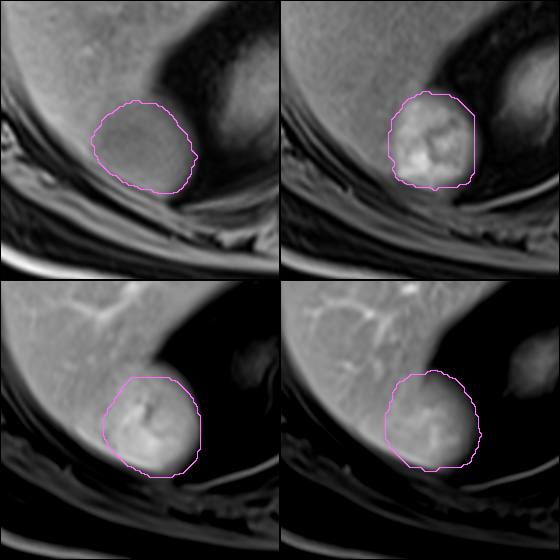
MRI of the liver with gadolinium, four enlarged views of one part of the liver in one picture.
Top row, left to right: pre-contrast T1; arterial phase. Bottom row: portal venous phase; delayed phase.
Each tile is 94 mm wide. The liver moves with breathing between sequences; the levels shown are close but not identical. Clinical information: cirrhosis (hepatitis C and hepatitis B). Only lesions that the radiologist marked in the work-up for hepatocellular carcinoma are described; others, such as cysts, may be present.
Description: This image shows a 50 mm lesion in segments VI and VII. It is darker than the liver on pre-contrast T1. It shows arterial phase hyperenhancement. It stays brighter than the liver in the portal venous phase (no washout). It is about isointense to the liver in the delayed phase. The radiologist also recorded an enhancing capsule. It is cut away from its widest part on these views.
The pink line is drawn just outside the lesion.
IMPRESSION: 50 mm lesion in segments VI and VII. Major LI-RADS features recorded: arterial phase hyperenhancement and an enhancing capsule. Further features on the exam: necrosis. LI-RADS category LR-5 (definitely HCC). HCC by imaging criteria.